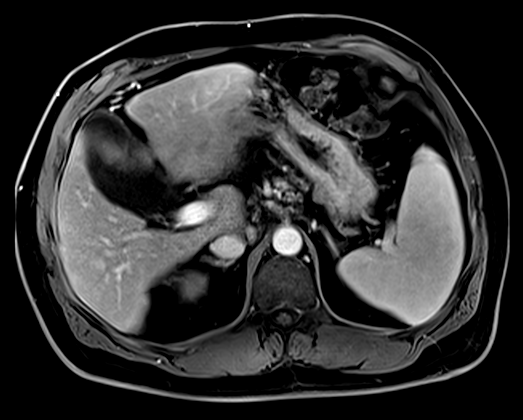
MRI of the liver, axial slice.
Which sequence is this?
Fat-suppressed T1, portal venous phase.
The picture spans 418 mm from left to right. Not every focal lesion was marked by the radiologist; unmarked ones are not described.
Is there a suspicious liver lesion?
A 21 mm segment VI lesion is seen. It shows no washout in the portal venous phase and has no enhancing capsule.
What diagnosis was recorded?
With all sequences, the radiologist's category is LI-RADS category LR-3 (intermediate probability of malignancy). Recorded as a presumed dysplastic nodule; not diagnosed as HCC.